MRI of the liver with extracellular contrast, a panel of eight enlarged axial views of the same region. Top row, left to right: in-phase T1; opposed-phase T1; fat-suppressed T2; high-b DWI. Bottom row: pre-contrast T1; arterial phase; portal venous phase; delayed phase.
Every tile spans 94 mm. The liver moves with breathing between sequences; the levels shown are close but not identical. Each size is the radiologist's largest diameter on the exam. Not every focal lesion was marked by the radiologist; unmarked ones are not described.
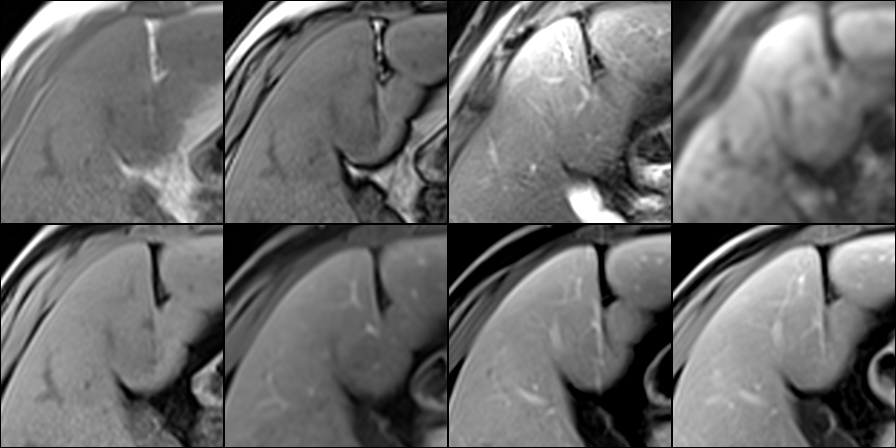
Impression: No hepatocellular carcinoma was diagnosed in this patient. Known cirrhosis.